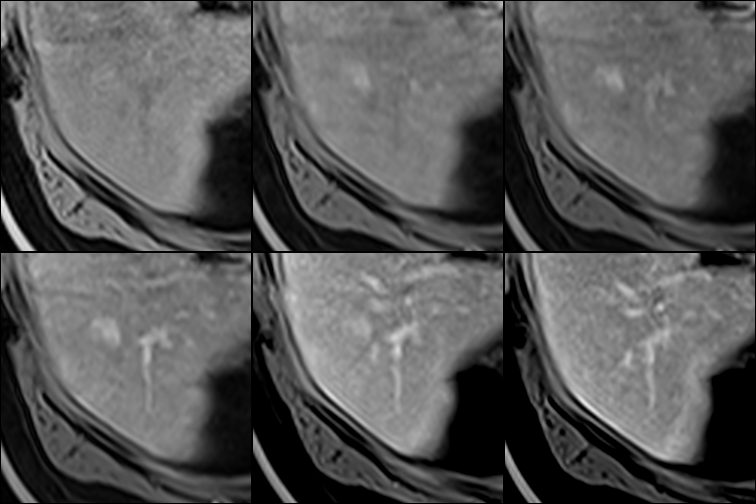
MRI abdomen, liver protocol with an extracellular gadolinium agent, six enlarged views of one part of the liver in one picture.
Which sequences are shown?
Tiles from left to right. Upper row: pre-contrast T1; first of three arterial acquisitions; arterial phase, second of three in one breath-hold. Lower row: third of three arterial acquisitions; portal venous phase; delayed phase.
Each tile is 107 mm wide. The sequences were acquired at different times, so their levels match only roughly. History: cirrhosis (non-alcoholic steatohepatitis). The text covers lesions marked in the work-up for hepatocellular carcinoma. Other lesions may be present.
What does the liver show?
A 2.1 cm observation in segment VI is seen. It has nearly the same signal as the liver on pre-contrast T1. It enhances more than the liver in the arterial phase. It shows no washout in the portal venous phase and has no enhancing capsule. It cannot be told from the liver in the delayed phase.
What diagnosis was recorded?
2.1 cm observation in segment VI. LR-3 (intermediate probability of malignancy). The major features alone would give LR-4; the radiologist chose one step lower. Recorded as a presumed dysplastic nodule; not diagnosed as HCC.